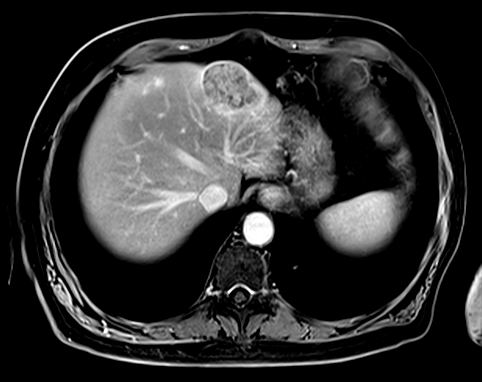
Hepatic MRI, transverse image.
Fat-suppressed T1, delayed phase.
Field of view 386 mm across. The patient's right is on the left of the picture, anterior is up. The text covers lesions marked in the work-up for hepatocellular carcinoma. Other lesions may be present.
- Findings: An observation of 62 mm in segments II and III is seen. It is darker than the liver in the delayed phase (washout). It is cut away from its widest part here. The radiologist also recorded an enhancing capsule in the delayed phase.
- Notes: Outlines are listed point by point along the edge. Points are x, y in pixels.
- Position: Outline of the observation: (226, 66) (235, 66) (240, 72) (255, 77) (262, 88) (262, 99) (252, 104) (230, 104) (229, 107) (223, 104) (217, 108) (204, 87) (204, 77).
- Impression: With all sequences, the radiologist's category is LI-RADS LR-5. Diagnosed as hepatocellular carcinoma on imaging.